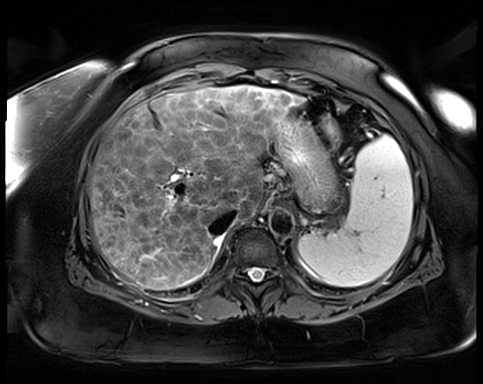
MRI of the liver, axial slice.
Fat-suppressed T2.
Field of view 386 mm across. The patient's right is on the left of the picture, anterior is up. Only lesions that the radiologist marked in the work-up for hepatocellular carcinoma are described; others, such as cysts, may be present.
No hepatocellular carcinoma was diagnosed in this patient. Known cirrhosis.